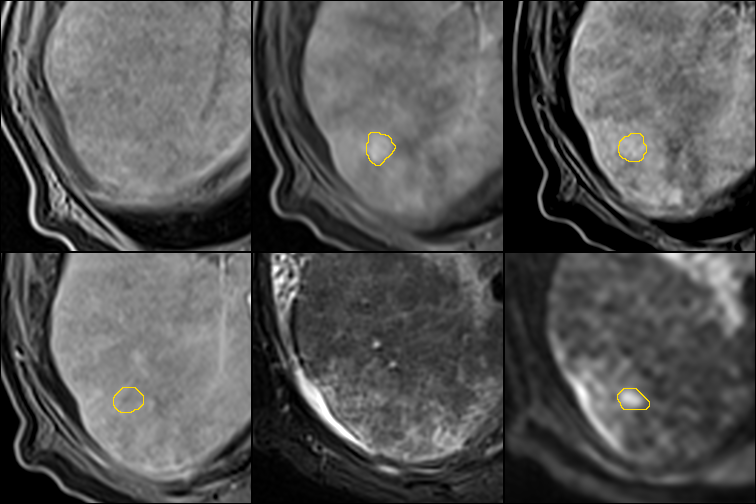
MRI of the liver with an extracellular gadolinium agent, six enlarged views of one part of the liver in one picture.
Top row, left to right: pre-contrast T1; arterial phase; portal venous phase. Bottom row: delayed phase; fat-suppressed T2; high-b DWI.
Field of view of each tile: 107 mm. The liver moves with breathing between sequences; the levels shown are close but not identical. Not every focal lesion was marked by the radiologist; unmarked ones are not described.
This image shows a 1.3 cm nodule in segment 7. It is hyperenhancing in the arterial phase. It stays brighter than the liver in the portal venous phase (no washout) and shows no capsule. It shows subtle washout in the delayed phase. It has high signal on high b-value diffusion. It cannot be told from the liver on pre-contrast T1.
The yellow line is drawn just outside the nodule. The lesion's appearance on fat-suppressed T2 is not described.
Major LI-RADS features recorded: arterial phase hyperenhancement and washout. LI-RADS category LR-5 (definitely HCC). Biopsy: moderately differentiated hepatocellular carcinoma.